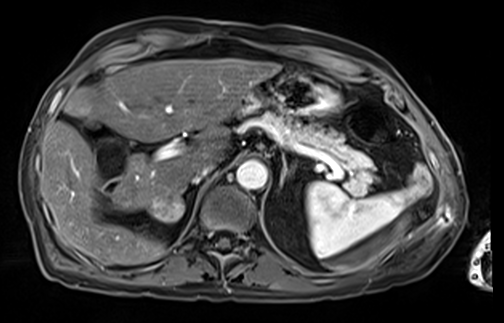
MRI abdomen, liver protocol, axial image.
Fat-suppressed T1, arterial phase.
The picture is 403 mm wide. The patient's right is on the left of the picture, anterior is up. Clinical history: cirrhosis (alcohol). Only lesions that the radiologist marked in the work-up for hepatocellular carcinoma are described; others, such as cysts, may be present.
Reading: This image shows a lesion of 35 mm in segment 7. It enhances more than the liver in the arterial phase.
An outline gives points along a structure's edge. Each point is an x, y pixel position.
Outline of the lesion: 161,194 172,194 185,201 185,206 182,209 182,212 171,222 157,221 151,214 154,201.